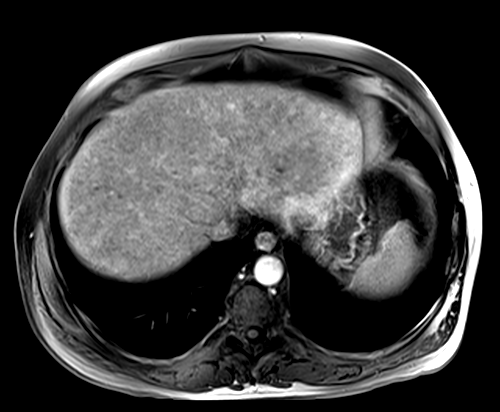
Liver MRI, transverse image.
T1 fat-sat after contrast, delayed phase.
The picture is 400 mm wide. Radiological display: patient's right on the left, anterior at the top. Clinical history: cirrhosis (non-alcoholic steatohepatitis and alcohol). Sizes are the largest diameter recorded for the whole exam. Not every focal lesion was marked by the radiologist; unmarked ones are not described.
This image shows an observation of 2.8 cm in segment 2. It washes out in the delayed phase and is bordered by an enhancing capsule. On the whole exam it was read as LI-RADS LR-5. HCC by imaging criteria.